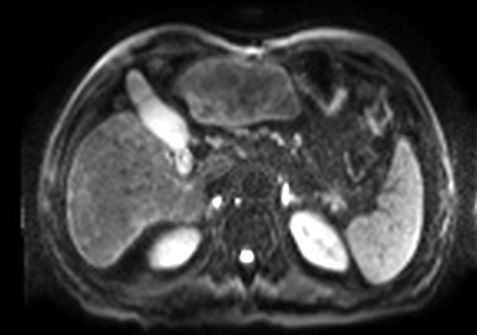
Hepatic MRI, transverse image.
DWI at high b-value (b = 800).
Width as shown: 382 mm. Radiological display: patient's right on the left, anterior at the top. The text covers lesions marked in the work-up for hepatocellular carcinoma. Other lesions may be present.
IMPRESSION: No hepatocellular carcinoma was diagnosed in this patient. Known cirrhosis.